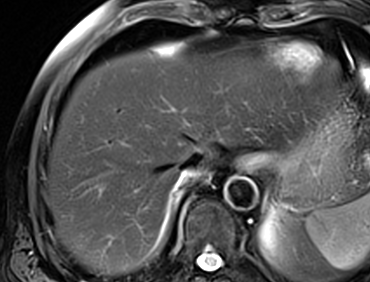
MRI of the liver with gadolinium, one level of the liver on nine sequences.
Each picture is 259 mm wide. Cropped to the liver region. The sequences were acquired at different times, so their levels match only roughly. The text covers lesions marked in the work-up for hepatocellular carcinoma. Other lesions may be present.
Image 1 of 9: T2 with fat suppression.
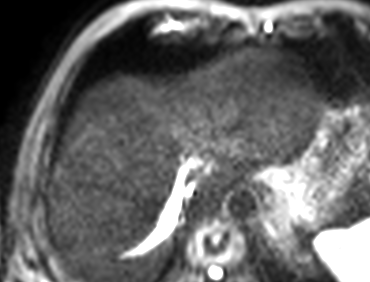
Image 2 of 9: Diffusion-weighted, high b-value (b = 800 s/mm²).
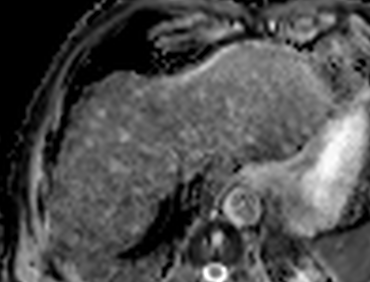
Image 3 of 9: Apparent diffusion coefficient map.
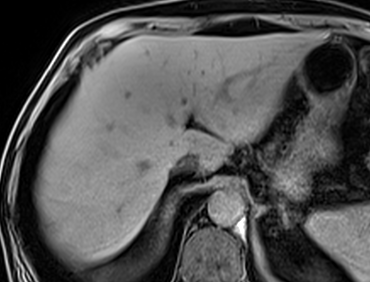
Image 4 of 9: Pre-contrast T1 with fat suppression.
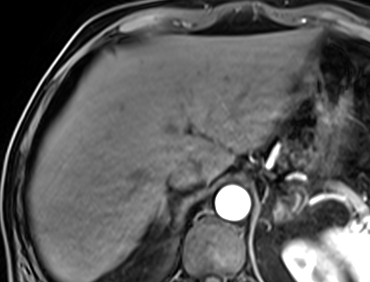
Image 5 of 9: Arterial phase, first of three in one breath-hold.
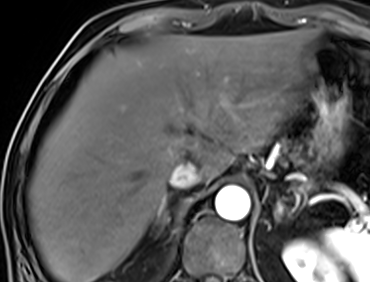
Image 6 of 9: Second of three arterial acquisitions.
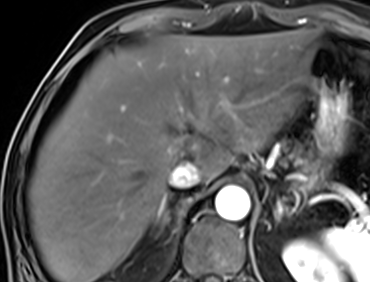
Image 7 of 9: Third of three arterial acquisitions.
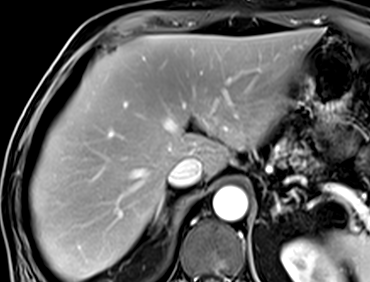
Image 8 of 9: Fat-suppressed T1, portal venous phase.
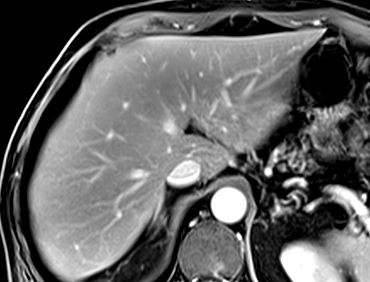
Image 9 of 9: T1 fat-sat after contrast, delayed phase.
This patient had no HCC. Chronic liver disease without cirrhosis.